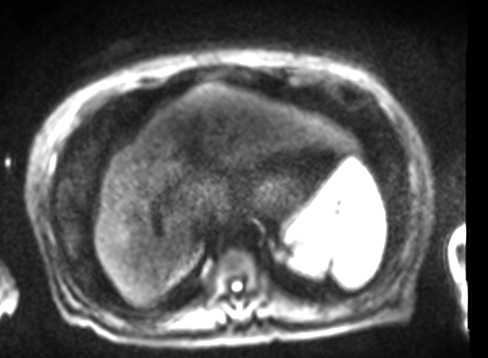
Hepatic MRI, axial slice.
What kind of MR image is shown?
Diffusion-weighted, high b-value (b = 800).
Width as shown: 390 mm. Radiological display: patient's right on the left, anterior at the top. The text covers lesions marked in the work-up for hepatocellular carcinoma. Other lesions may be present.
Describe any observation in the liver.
This image shows a 1.5 cm segment 6 lesion. It is slightly brighter than the liver on high b-value diffusion. This slice passes off its center.
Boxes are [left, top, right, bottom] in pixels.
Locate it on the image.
Position of the lesion: [119, 232, 129, 244].
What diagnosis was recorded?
With all sequences, the radiologist's category is LR-5 (definitely HCC). HCC by imaging criteria.